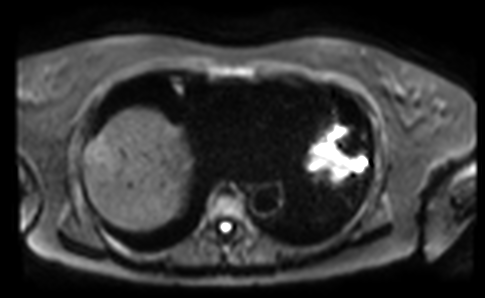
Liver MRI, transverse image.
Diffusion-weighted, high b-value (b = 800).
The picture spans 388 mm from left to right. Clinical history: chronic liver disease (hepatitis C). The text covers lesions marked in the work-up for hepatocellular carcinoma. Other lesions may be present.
IMPRESSION: No hepatocellular carcinoma was diagnosed in this patient.